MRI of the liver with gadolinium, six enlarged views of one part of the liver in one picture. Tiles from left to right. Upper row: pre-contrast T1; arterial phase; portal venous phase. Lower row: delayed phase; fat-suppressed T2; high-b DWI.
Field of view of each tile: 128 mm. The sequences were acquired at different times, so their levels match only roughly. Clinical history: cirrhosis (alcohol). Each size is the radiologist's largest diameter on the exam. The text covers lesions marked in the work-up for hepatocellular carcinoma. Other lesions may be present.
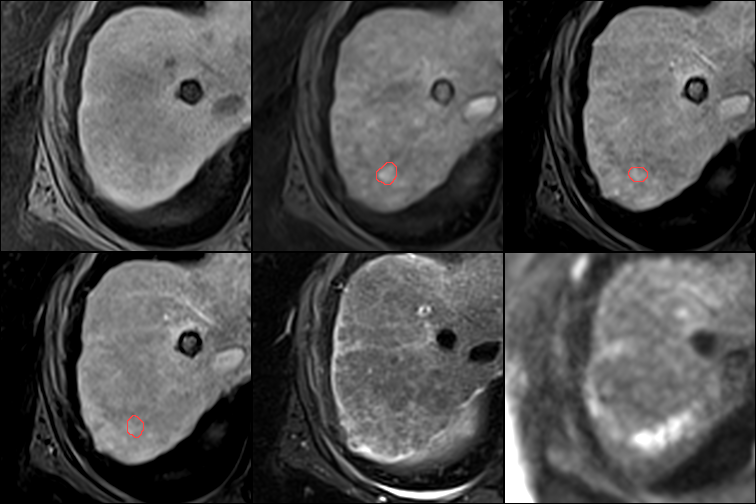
This image shows a 1.1 cm segment VIII nodule. It enhances more than the liver in the arterial phase. It remains hyperintense to the liver in the portal venous phase without washout and has no enhancing capsule. It does not wash out in the delayed phase. It has no correlate on pre-contrast T1, on T2 or on high b-value diffusion. It is small, is seen only after contrast and enhances in the arterial phase without washout, which fits nodule-like arterial phase hyperenhancement (NAPH).
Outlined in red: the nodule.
Major features: arterial phase hyperenhancement. LR-3 (intermediate probability of malignancy). Recorded as a presumed dysplastic nodule; not diagnosed as HCC.